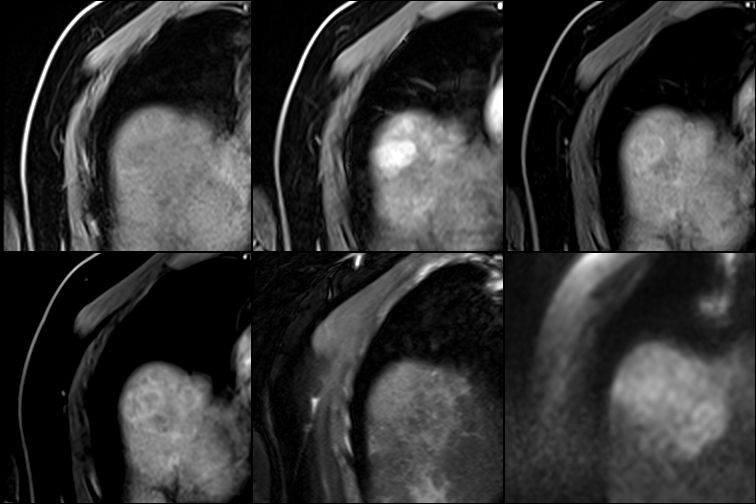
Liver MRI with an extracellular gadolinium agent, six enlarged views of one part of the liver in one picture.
Top row, left to right: pre-contrast T1; arterial phase; portal venous phase. Bottom row: delayed phase; fat-suppressed T2; high-b DWI.
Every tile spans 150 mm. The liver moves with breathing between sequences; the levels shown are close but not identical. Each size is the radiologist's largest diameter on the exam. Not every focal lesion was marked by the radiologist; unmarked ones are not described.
A 70 mm lesion in segment 8 is seen. It has nearly the same signal as the liver on pre-contrast T1. It is hyperenhancing in the arterial phase. It is brighter than the liver in the portal venous phase. It is about isointense to the liver in the delayed phase. It is slightly brighter than the liver on T2. It has high signal on high b-value diffusion. The radiologist also recorded an enhancing capsule. Washout was recorded for this lesion and is subtle at most on these views. These views pass off its widest part.
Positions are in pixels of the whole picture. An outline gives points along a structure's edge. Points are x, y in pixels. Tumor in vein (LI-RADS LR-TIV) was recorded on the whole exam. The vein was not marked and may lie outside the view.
On the high-b DWI tile, the outline of the lesion runs through 652,344 689,355 714,373 727,396 724,431 688,459 663,457 643,449 615,396 615,380 622,365 635,352. Also recorded: mosaic architecture, blood products in the lesion and necrosis. Recorded as hepatocellular carcinoma.